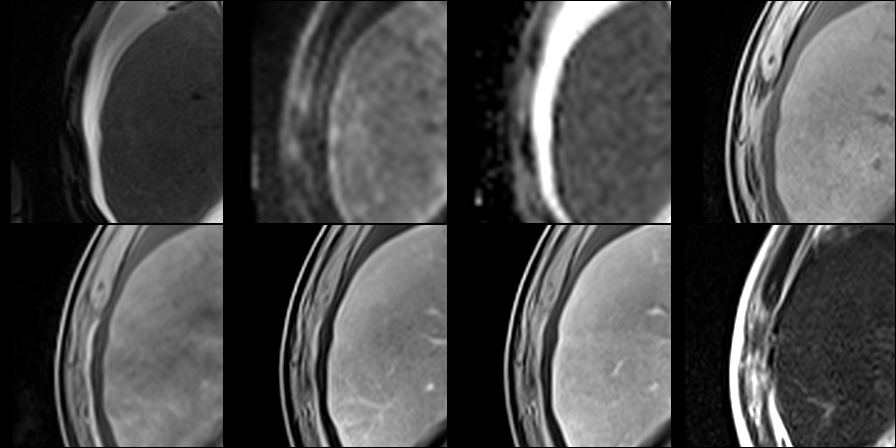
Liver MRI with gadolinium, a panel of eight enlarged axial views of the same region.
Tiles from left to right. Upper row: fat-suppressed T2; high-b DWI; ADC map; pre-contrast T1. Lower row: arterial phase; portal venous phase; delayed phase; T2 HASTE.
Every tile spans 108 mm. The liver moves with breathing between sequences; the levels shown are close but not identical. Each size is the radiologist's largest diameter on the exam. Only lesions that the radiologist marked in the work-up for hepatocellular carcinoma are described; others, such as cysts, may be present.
Impression: No hepatocellular carcinoma was diagnosed in this patient. Known cirrhosis.